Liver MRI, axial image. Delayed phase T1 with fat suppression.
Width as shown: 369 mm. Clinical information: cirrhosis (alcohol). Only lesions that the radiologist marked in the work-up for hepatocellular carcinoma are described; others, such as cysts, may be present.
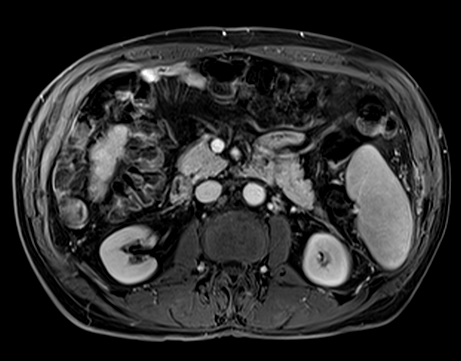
Findings: This image shows a 23 mm lesion in segment 6. It washes out in the delayed phase. This slice passes off its center. The radiologist also recorded an enhancing capsule in the delayed phase.
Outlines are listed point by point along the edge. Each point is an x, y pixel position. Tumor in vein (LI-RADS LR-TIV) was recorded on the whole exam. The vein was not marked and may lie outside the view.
The outline of the lesion runs through 96,183 104,183 106,185 106,191 102,196 96,194 90,189 92,185.